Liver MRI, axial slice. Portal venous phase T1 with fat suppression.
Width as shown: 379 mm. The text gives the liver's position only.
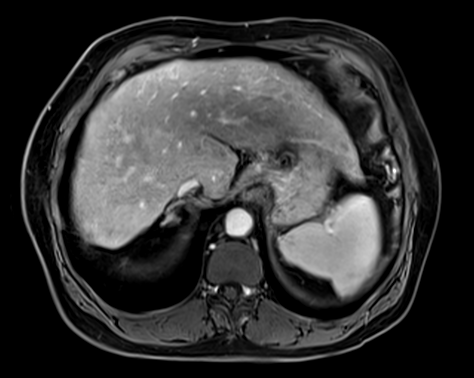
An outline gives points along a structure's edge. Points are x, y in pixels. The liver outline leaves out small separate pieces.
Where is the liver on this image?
The outline of the liver runs through 213,64 242,64 265,68 282,74 289,80 301,86 334,117 352,150 352,156 356,167 354,174 356,175 354,176 348,172 347,169 335,159 317,153 313,150 306,149 290,141 237,141 212,129 202,128 200,132 207,139 233,157 233,166 226,178 224,186 217,193 210,193 206,189 204,181 198,173 190,172 185,174 177,181 177,184 169,198 162,203 157,211 142,227 115,244 97,241 84,229 78,220 77,173 90,132 105,105 126,87 151,75 163,71 175,70 187,65.